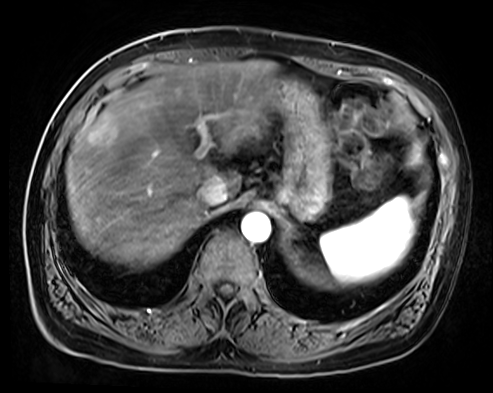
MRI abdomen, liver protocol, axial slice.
T1 fat-sat after contrast, arterial phase.
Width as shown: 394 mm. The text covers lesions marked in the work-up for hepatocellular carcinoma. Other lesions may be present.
FINDINGS: This image shows an observation of 35 mm in segment 8. It shows arterial phase hyperenhancement. 9 mm observation in segment 4. It shows arterial phase hyperenhancement.
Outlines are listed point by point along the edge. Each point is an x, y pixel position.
The outline of the observation in segment 8 runs through (103, 113) (110, 113) (117, 117) (117, 136) (111, 144) (106, 147) (100, 147) (98, 145) (92, 144) (88, 139) (89, 134) (95, 132) (98, 128) (99, 120). Outline of the observation in segment 4: (178, 87) (181, 90) (180, 95) (176, 94) (176, 89).
IMPRESSION: Whole exam. The observation in segment 8: LR-5, biopsy-proven HCC. The observation in segment 4: LR-4, presumed dysplastic nodule.